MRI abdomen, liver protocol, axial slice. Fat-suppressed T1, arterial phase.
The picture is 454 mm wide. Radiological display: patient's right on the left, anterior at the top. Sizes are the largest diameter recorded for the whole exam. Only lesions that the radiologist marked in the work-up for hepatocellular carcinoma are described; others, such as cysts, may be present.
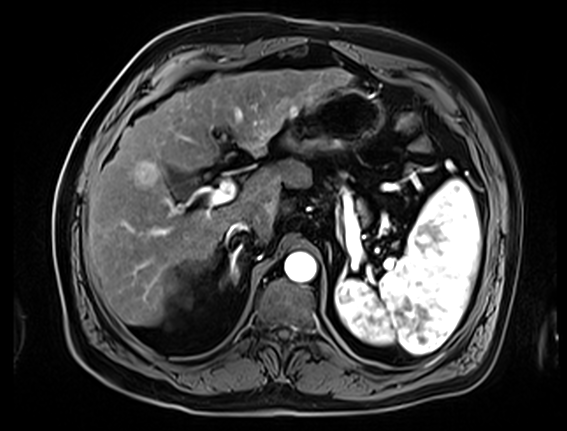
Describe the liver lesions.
This image shows a 48 mm segment V mass. It enhances more than the liver in the arterial phase. This slice passes off its center.